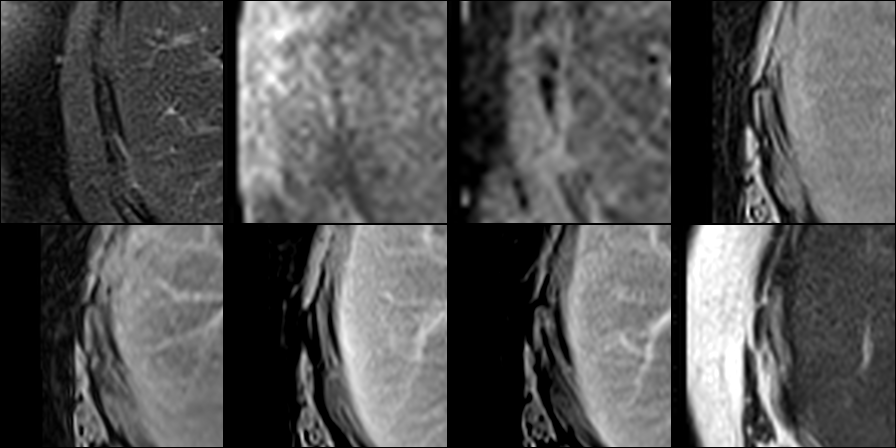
MRI abdomen, liver protocol with an extracellular gadolinium agent, eight enlarged views of one part of the liver in one picture.
Top row, left to right: fat-suppressed T2; high-b DWI; ADC map; pre-contrast T1. Bottom row: arterial phase; portal venous phase; delayed phase; T2 HASTE.
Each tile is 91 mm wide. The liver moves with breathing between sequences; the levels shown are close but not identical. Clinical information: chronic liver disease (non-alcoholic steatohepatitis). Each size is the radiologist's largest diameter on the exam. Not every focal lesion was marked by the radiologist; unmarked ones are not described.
Impression: This patient had no HCC.